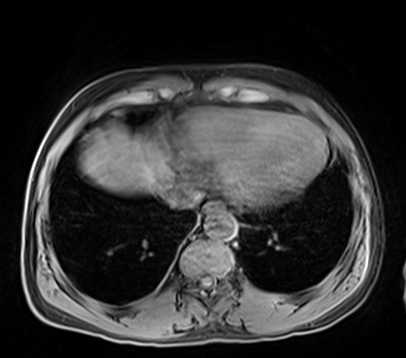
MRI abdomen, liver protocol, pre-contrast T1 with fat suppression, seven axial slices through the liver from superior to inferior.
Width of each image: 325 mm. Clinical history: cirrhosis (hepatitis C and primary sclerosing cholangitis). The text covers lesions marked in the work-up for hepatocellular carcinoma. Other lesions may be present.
Image 1
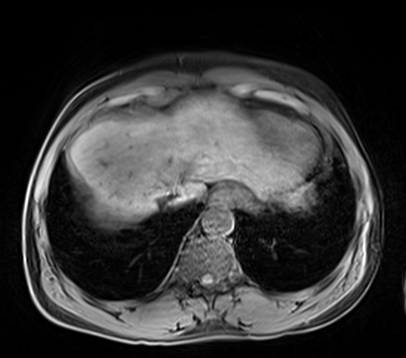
Image 2
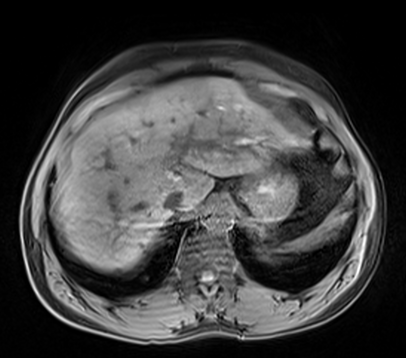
Image 3
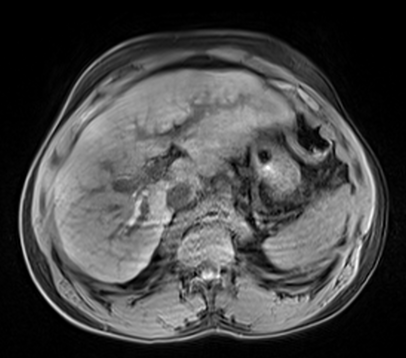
Image 4
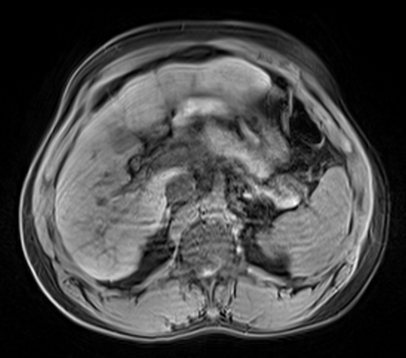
Image 5
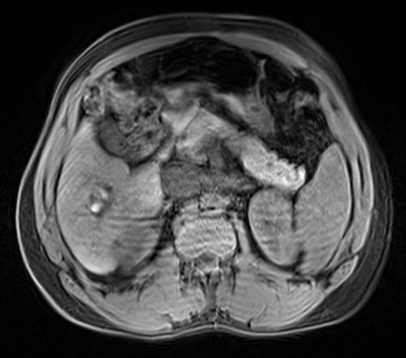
Image 6
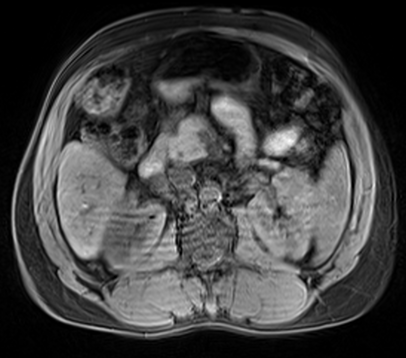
Image 7
{"impression": "No hepatocellular carcinoma was diagnosed in this patient."}